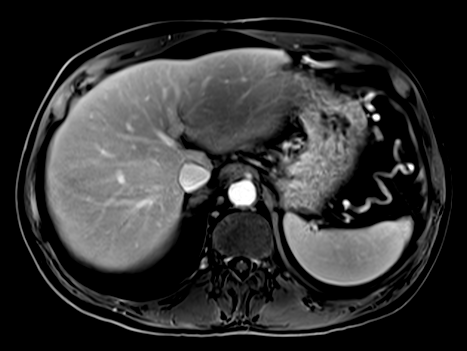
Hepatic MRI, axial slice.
Fat-suppressed T1, delayed phase.
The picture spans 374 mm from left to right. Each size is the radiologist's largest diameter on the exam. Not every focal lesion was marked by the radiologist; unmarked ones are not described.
- Impression: No HCC was found on this exam. Background: cirrhosis.